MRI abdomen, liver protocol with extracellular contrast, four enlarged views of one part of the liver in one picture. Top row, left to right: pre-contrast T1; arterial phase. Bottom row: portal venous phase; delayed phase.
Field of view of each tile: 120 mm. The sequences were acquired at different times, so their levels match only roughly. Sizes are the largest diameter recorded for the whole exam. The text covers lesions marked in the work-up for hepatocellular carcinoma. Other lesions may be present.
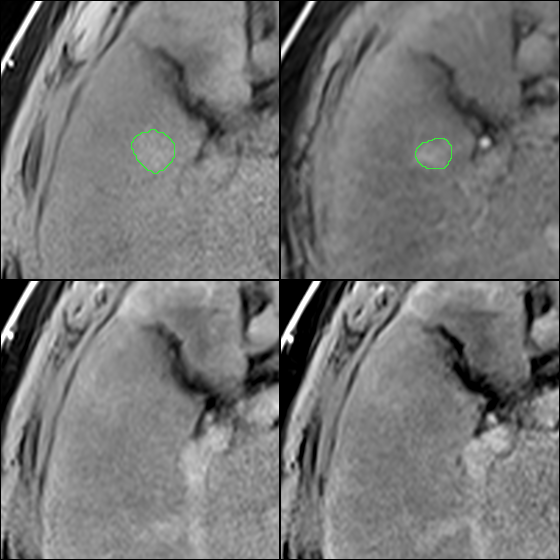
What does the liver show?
This image shows a nodule of 18 mm in segment V. It has high signal on pre-contrast T1. It shows arterial phase hyperenhancement. It is not visible in the portal venous phase or in the delayed phase.
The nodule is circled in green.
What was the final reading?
Nodule of 18 mm in segment V. Major LI-RADS features recorded: arterial phase hyperenhancement. LR-3, intermediate probability of malignancy. Biopsy showed well differentiated hepatocellular carcinoma.